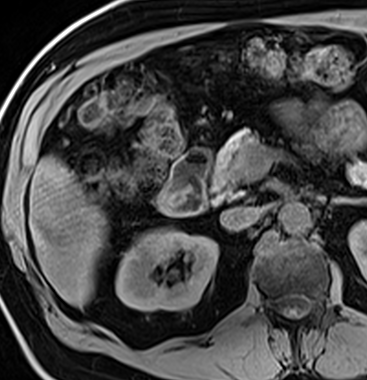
Liver MRI with extracellular contrast, one level of the liver on six sequences.
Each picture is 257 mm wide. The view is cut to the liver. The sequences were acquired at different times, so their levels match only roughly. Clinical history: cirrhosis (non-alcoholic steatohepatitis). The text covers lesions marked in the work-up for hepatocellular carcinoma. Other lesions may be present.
(1/6) Unenhanced T1 fat-sat. An 18 mm segment 5 lesion can be seen on pre-contrast T1.
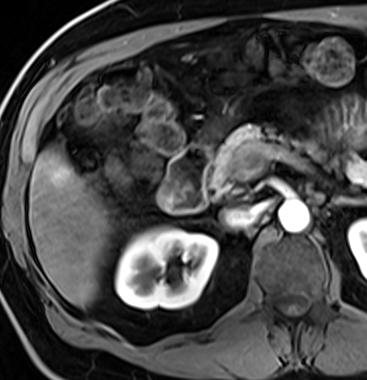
(2/6) First of three arterial acquisitions.
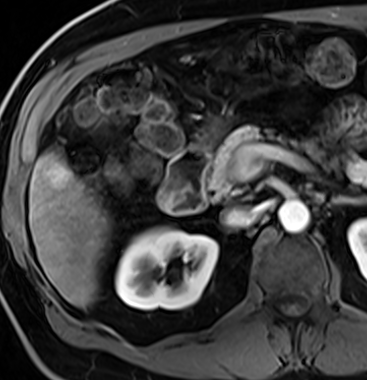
(3/6) Second of three arterial acquisitions.
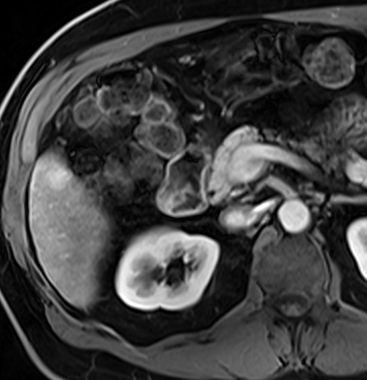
(4/6) Third of three arterial acquisitions. The lesion is hyperenhancing in the arterial phase.
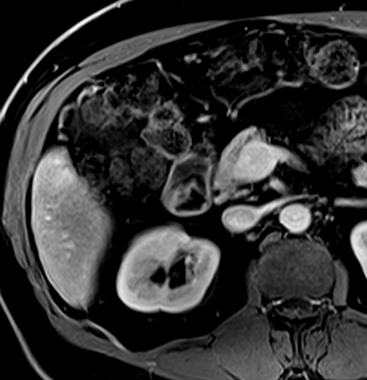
(5/6) Fat-suppressed T1, portal venous phase. The lesion remains hyperintense to the liver in the portal venous phase without washout and shows no capsule.
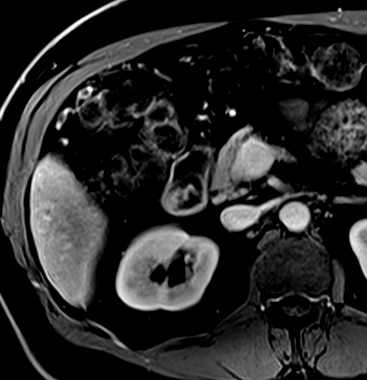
(6/6) Delayed phase T1 with fat suppression. The lesion does not wash out in the delayed phase.
Major features: arterial phase hyperenhancement. LR-4 (probably HCC). The major features alone give LR-3; ancillary features allow a step up to LR-4. Recorded as a presumed dysplastic nodule; not diagnosed as HCC.